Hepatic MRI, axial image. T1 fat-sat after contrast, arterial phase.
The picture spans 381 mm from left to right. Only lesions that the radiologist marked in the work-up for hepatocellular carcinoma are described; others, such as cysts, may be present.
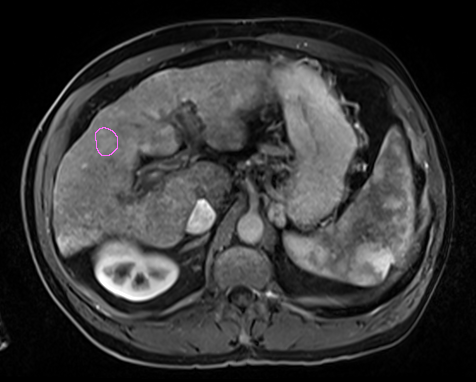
FINDINGS: A 28 mm lesion in segment VIII is seen. It is hyperintense in the arterial phase. It is cut away from its widest part here.
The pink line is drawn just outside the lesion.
Impression: Reading of the full exam: LI-RADS category LR-5 (definitely HCC). Diagnosed as hepatocellular carcinoma on imaging.